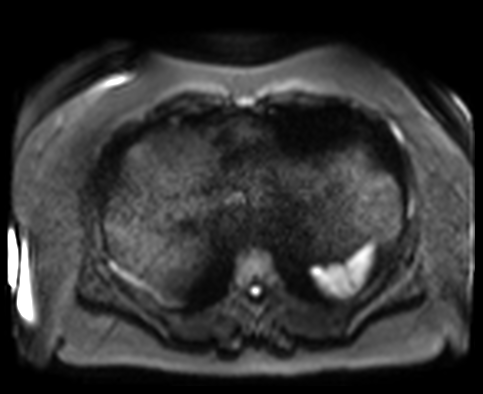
MRI of the liver, DWI at high b-value, b800, seven axial slices through the liver from superior to inferior.
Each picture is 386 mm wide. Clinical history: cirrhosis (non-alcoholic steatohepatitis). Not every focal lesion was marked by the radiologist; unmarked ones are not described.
(1/7)
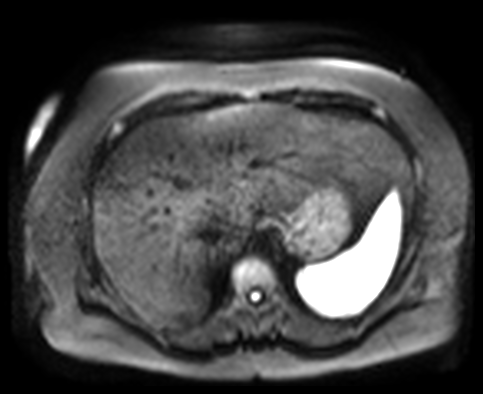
(2/7)
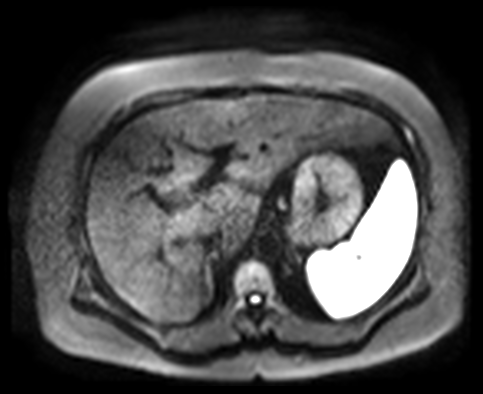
(3/7)
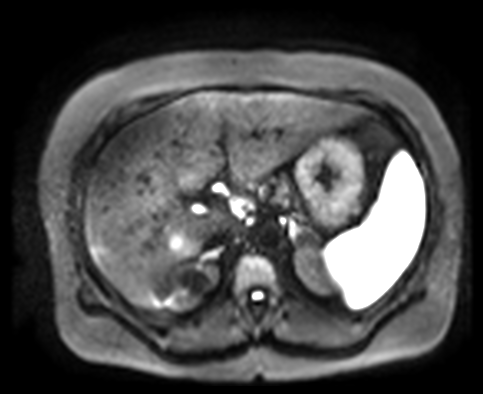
(4/7)
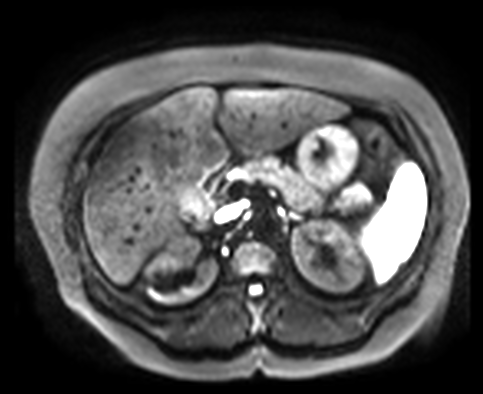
(5/7)
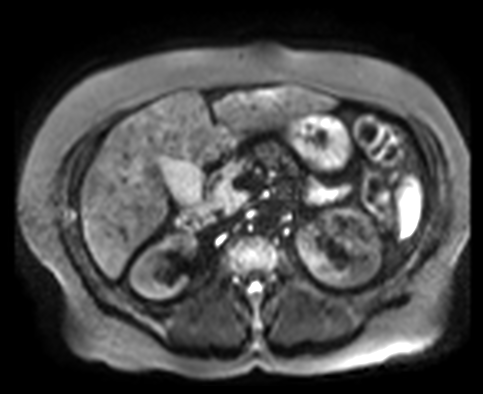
(6/7)
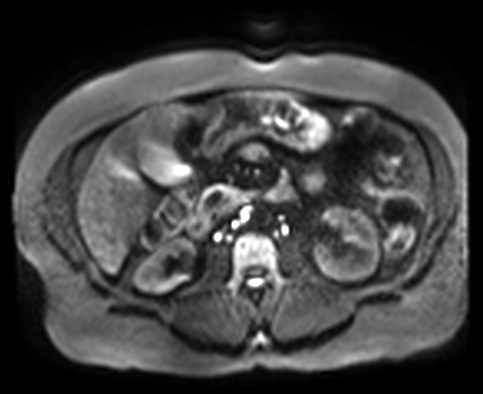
(7/7)
No hepatocellular carcinoma was diagnosed in this patient.